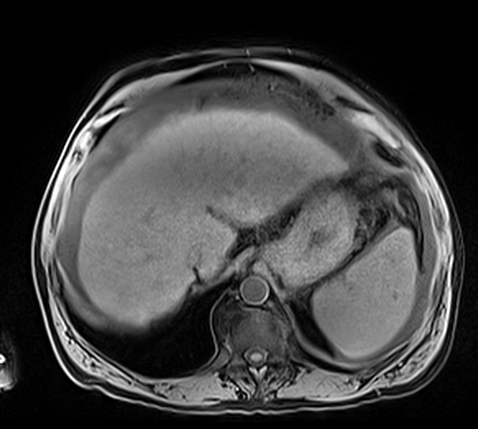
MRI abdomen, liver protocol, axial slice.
Fat-suppressed T1 before contrast.
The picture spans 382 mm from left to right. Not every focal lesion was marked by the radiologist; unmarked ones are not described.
There is a 15 mm segment 7 lesion. It has nearly the same signal as the liver on pre-contrast T1. This slice passes off its center.
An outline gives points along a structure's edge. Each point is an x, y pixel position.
Outline of the lesion: 140,248 143,248 147,255 147,258 144,260 140,260 136,253.